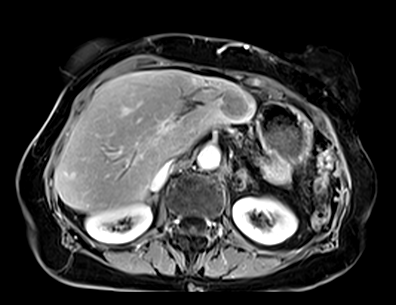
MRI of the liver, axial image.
Fat-suppressed T1, delayed phase.
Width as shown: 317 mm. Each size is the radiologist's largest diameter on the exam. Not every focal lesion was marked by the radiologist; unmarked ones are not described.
Reading: Lesion of 32 mm in the liver. It washes out in the delayed phase and is bordered by an enhancing capsule.